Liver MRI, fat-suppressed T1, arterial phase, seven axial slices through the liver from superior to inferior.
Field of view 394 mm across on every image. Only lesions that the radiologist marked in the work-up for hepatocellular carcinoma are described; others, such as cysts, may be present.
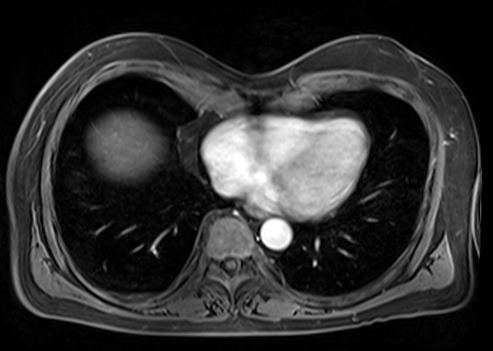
Image 1 of 7
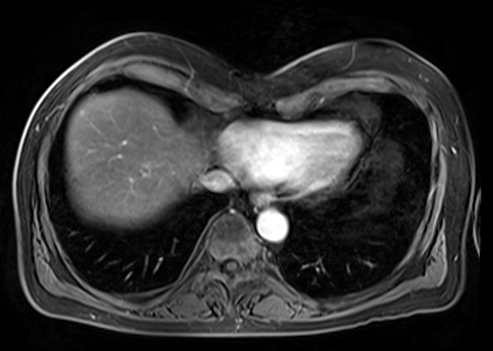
Image 2 of 7
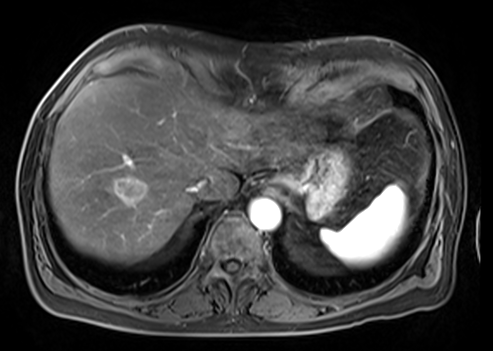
Image 3 of 7: A 3.0 cm segment VII observation enhances more than the liver in the arterial phase.
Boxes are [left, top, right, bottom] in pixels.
Bounding box of the observation: [116, 181, 148, 202].
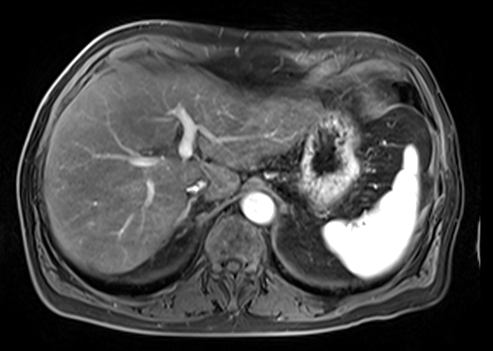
Image 4 of 7
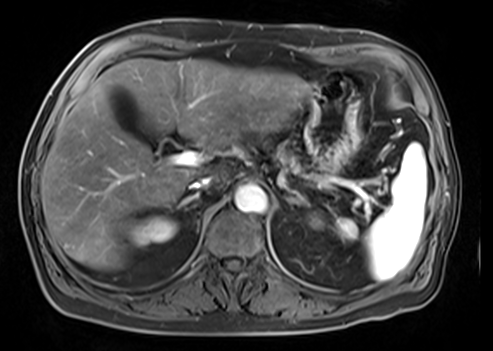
Image 5 of 7
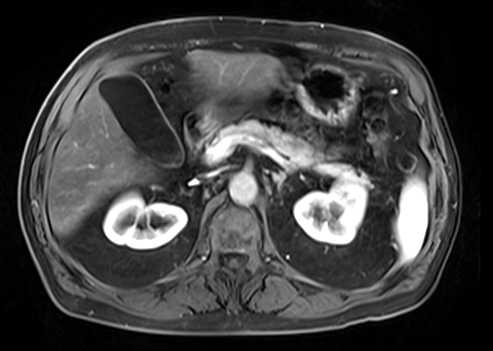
Image 6 of 7
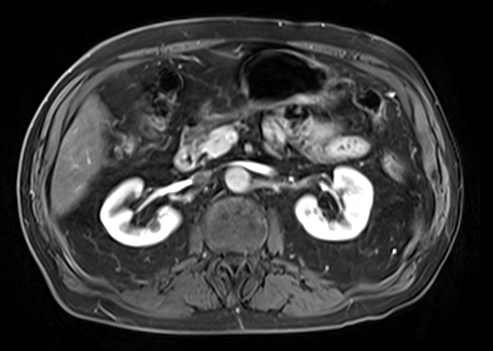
Image 7 of 7
Conclusion: Marked on the whole exam (one): 3.0 cm segment VII observation, LR-5, biopsy-proven HCC. Recorded pattern: single tumor; Barcelona criteria: early stage. Known cirrhosis. The radiologist recorded no cirrhotic distortion.